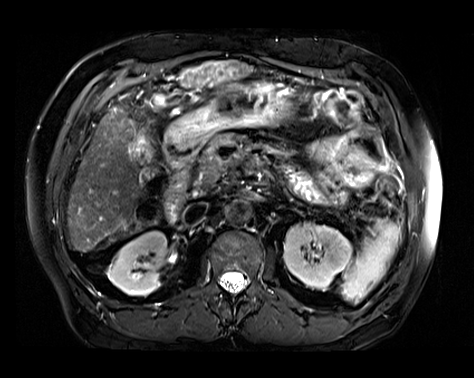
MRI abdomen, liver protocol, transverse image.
T2 fat-sat.
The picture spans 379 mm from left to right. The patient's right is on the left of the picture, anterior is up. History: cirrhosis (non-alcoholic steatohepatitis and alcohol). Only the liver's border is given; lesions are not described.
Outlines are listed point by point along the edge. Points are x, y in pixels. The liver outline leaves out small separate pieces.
Liver outline: 116,108 124,113 136,127 128,141 128,151 132,161 138,167 136,181 137,195 133,205 119,222 93,245 84,249 76,243 71,231 70,197 79,182 85,162 92,151 105,120. A separate part of the liver in this plane: 214,63 239,64 249,68 249,70 246,73 228,76 207,84 195,84 183,87 179,83 178,78 182,74 190,73 200,67.